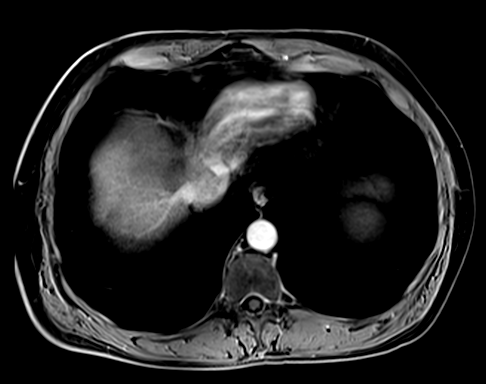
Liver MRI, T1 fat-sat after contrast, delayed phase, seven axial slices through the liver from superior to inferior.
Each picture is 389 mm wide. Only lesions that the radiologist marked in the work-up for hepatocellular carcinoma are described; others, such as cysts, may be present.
1.
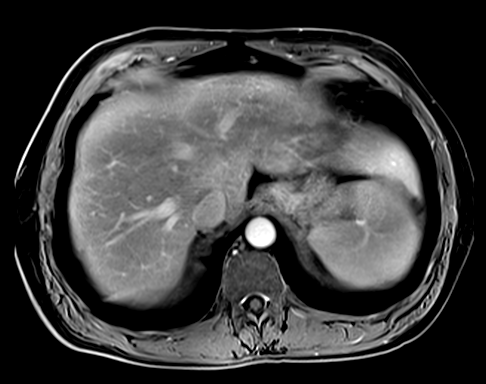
2.
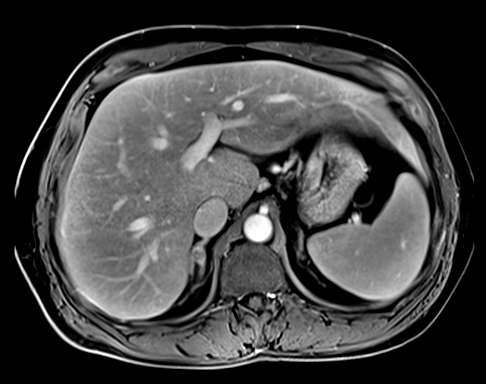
3.
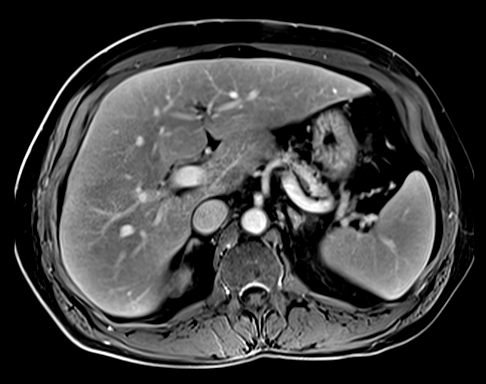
4.
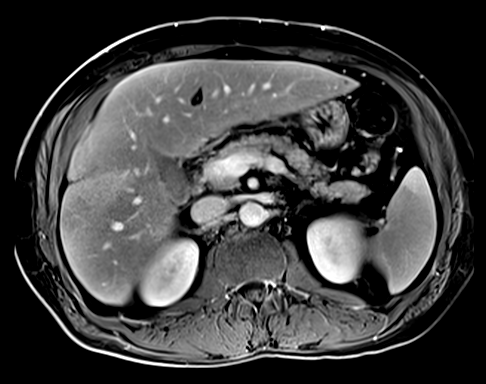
5.
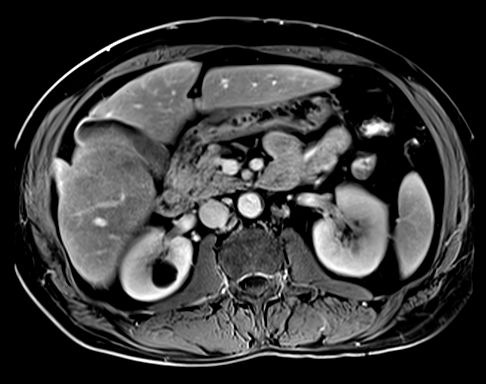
6.
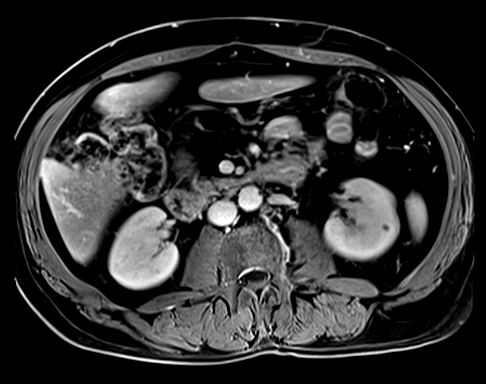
7.
This patient had no HCC. Background: cirrhosis.